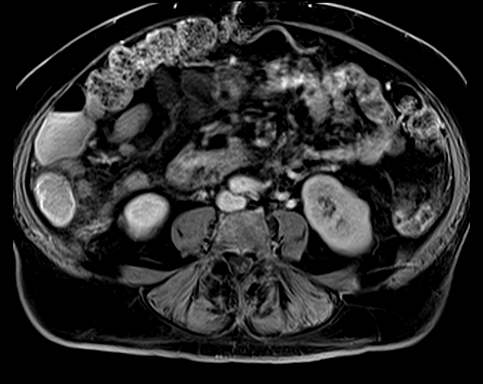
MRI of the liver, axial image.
Portal venous phase T1 with fat suppression.
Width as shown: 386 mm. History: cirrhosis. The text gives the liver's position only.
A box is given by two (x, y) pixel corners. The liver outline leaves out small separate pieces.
The liver lies within (117, 108)-(147, 132).